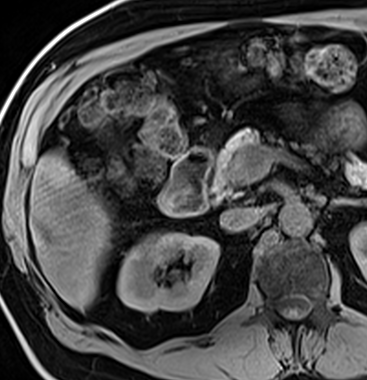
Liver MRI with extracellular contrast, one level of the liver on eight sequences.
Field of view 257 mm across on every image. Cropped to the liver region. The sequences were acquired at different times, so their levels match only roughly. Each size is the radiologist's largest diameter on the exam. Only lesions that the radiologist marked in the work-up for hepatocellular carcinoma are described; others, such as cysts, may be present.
(1/8) Unenhanced T1 fat-sat. An 18 mm segment 5 observation can be seen on pre-contrast T1.
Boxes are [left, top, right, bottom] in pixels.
Bounding box of the observation: [48, 169, 67, 188].
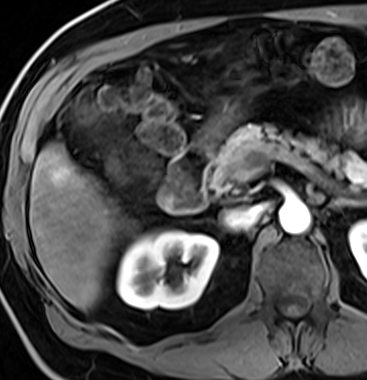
(2/8) First of three arterial acquisitions.
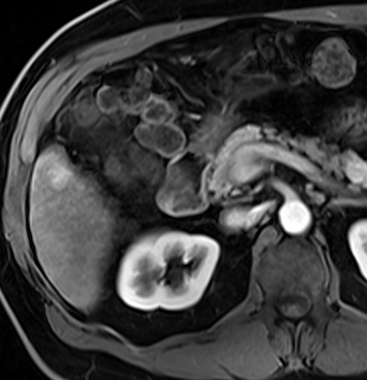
(3/8) Second of three arterial acquisitions.
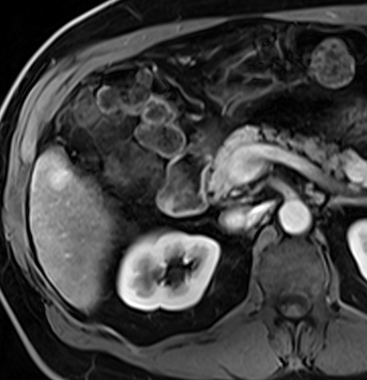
(4/8) Third of three arterial acquisitions. The observation shows arterial phase hyperenhancement. The observation lies within [47, 166, 70, 191].
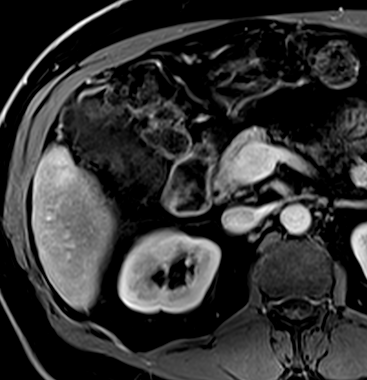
(5/8) Portal venous phase T1 with fat suppression. The observation stays brighter than the liver in the portal venous phase (no washout) and shows no capsule. Position of the observation: [53, 169, 74, 188].
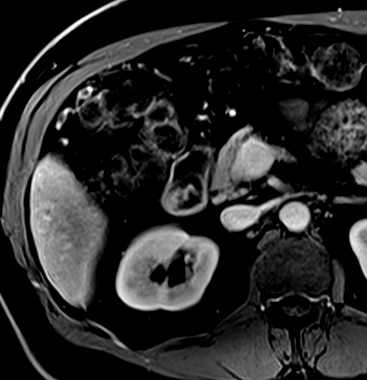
(6/8) Delayed phase T1 with fat suppression. The observation does not wash out in the delayed phase. The observation lies within [57, 173, 70, 188].
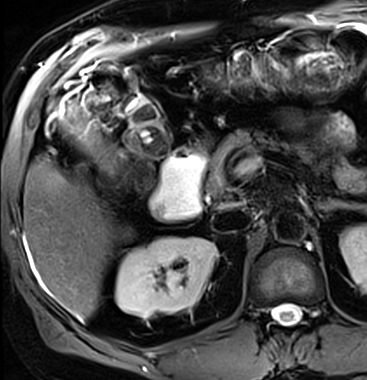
(7/8) Fat-suppressed T2. The observation is slightly brighter than the liver on T2. The observation lies within [44, 171, 61, 193].
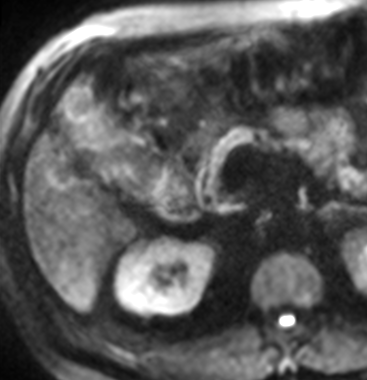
(8/8) Diffusion-weighted, high b-value, b800. The observation is hyperintense on high b-value diffusion. Bounding box of the observation: [46, 169, 56, 187].
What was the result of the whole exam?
18 mm segment 5 observation. Major LI-RADS features recorded: arterial phase hyperenhancement. LI-RADS category LR-4 (probably HCC). The major features alone give LR-3; ancillary features allow a step up to LR-4. Recorded as a presumed dysplastic nodule; not diagnosed as HCC.